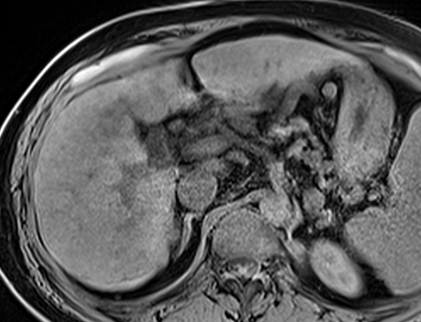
Hepatic MRI with extracellular contrast, six axial images at one level of the liver.
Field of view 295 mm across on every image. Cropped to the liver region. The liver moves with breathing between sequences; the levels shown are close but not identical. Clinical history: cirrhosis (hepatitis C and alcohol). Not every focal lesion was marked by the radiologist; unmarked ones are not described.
Image 1 of 6: Unenhanced T1 fat-sat. The 6 mm nodule in segment VI has no correlate on pre-contrast T1.
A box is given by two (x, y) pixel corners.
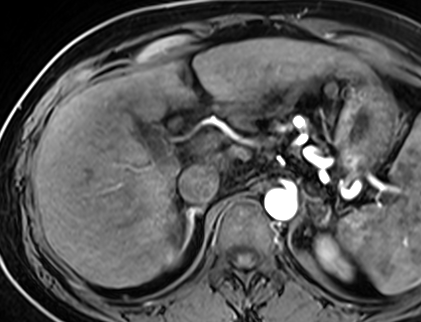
Image 2 of 6: Arterial phase, first of three in one breath-hold.
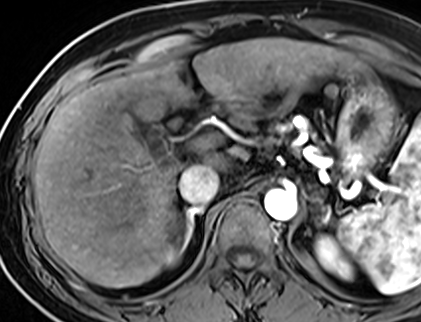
Image 3 of 6: Second of three arterial acquisitions.
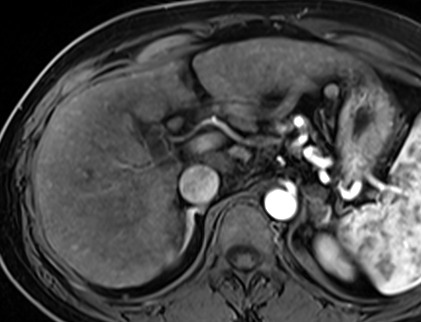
Image 4 of 6: Third of three arterial acquisitions. The nodule shows arterial phase hyperenhancement. The nodule lies within (72, 245)-(77, 249).
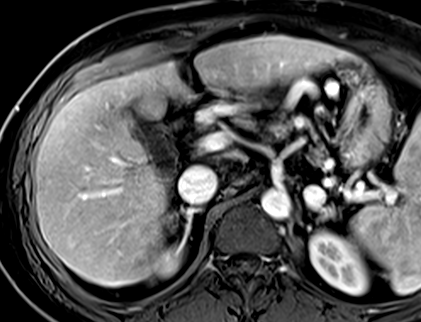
Image 5 of 6: T1 fat-sat after contrast, portal venous phase. The nodule stays brighter than the liver in the portal venous phase (no washout) and has no enhancing capsule. Position of the nodule: (68, 241)-(74, 246).
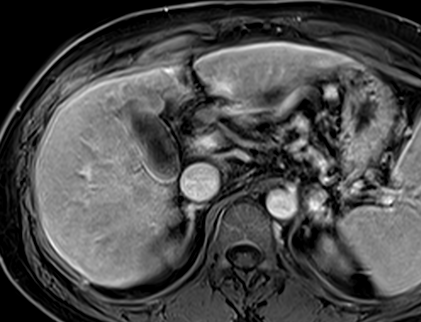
Image 6 of 6: Delayed phase T1 with fat suppression. The nodule is not visible in the delayed phase.
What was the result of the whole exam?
Nodule of 6 mm in segment VI. Major features: arterial phase hyperenhancement. LI-RADS LR-4. The major features alone give LR-3; ancillary features allow a step up to LR-4. Recorded as a presumed dysplastic nodule; not diagnosed as HCC.